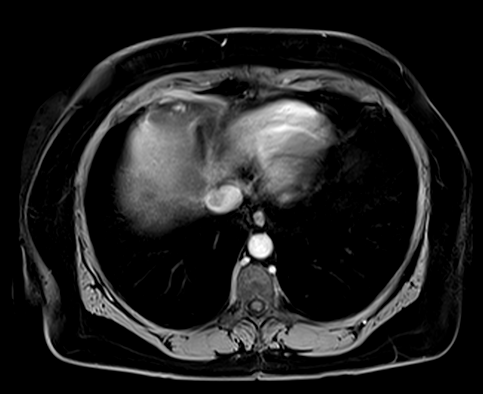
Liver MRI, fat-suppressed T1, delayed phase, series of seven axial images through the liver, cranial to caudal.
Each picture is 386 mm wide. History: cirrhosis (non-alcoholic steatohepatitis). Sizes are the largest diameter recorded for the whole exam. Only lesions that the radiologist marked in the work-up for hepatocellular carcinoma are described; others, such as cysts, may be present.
Image 1 of 7
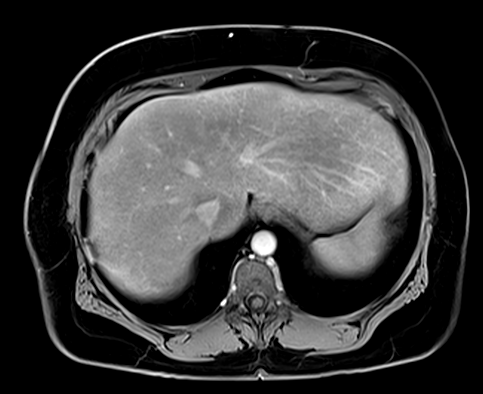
Image 2 of 7
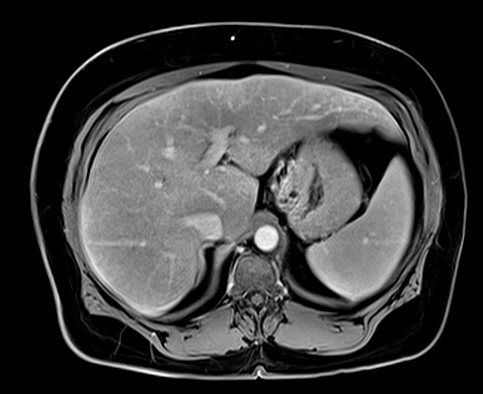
Image 3 of 7
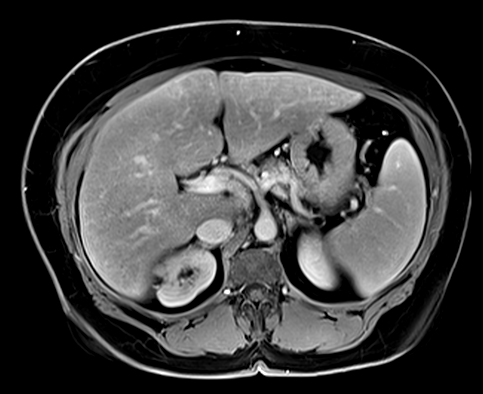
Image 4 of 7
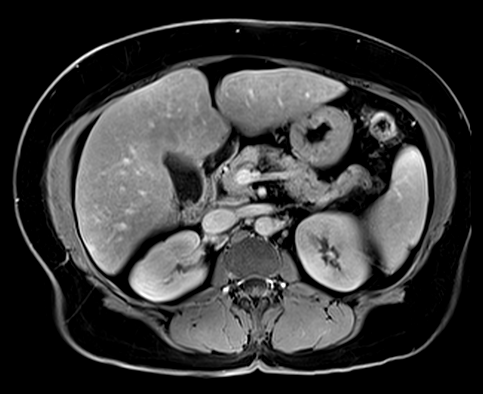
Image 5 of 7
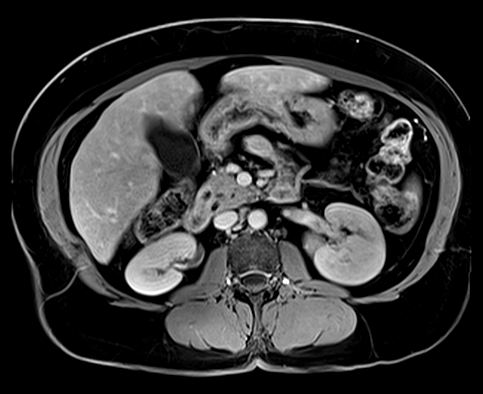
Image 6 of 7
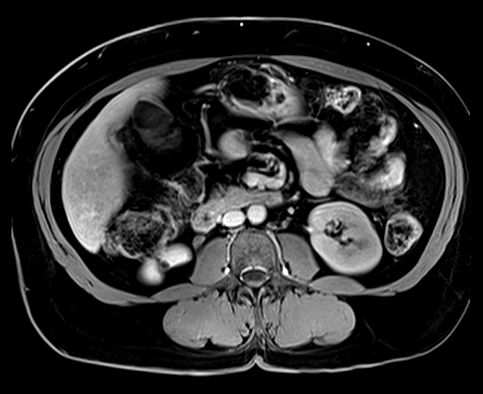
Image 7 of 7
Conclusion: This patient had no HCC.